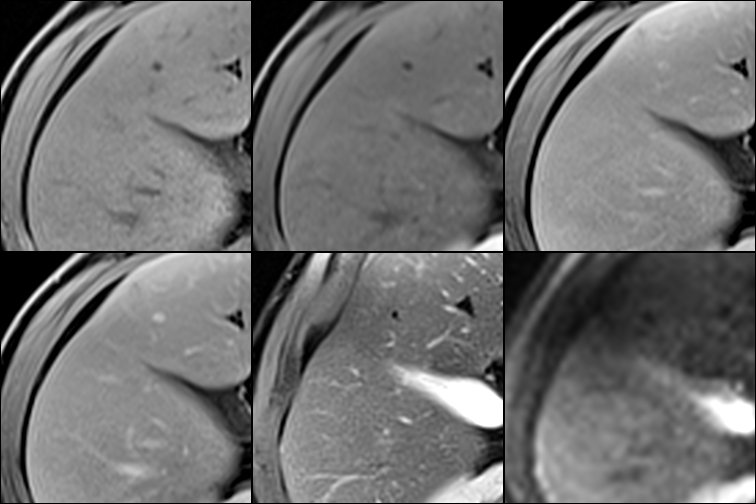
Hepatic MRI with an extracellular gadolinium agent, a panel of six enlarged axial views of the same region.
Top row, left to right: pre-contrast T1; arterial phase; portal venous phase. Bottom row: delayed phase; fat-suppressed T2; high-b DWI.
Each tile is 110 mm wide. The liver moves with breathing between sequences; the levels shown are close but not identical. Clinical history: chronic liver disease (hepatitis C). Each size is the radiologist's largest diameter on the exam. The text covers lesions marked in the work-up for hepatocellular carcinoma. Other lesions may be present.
IMPRESSION: This patient had no HCC.